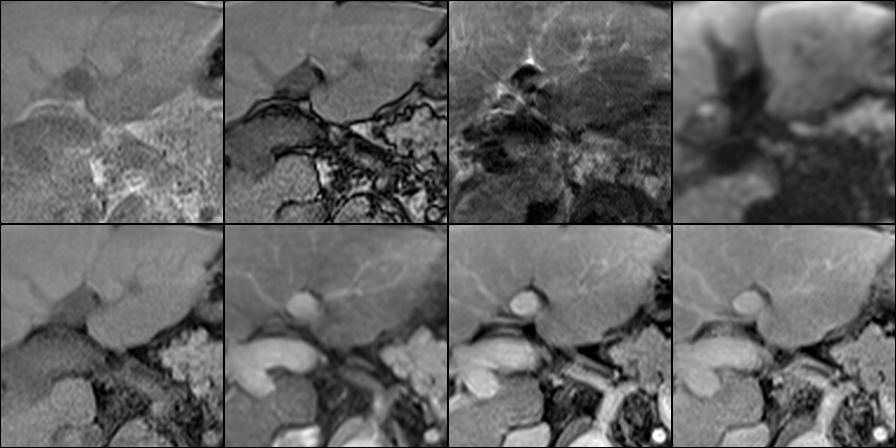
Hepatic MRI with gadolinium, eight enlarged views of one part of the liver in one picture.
Top row, left to right: in-phase T1; opposed-phase T1; fat-suppressed T2; high-b DWI. Bottom row: pre-contrast T1; arterial phase; portal venous phase; delayed phase.
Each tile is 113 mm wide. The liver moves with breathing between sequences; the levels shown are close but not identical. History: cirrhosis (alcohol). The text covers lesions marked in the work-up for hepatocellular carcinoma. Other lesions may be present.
- Findings: There is a 1.6 cm segment III lesion. It is slightly brighter than the liver on T2. It is mildly hyperintense on high b-value diffusion. It is about isointense to the liver on pre-contrast T1. It enhances more than the liver in the arterial phase. It shows no washout in the portal venous phase and shows no capsule. It shows no washout in the delayed phase.
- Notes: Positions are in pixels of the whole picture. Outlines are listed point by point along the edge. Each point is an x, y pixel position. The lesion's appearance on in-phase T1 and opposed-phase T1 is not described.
- Position: Outline of the lesion on the portal venous phase tile: (553, 278) (561, 278) (571, 288) (571, 297) (563, 303) (554, 303) (549, 300) (544, 291) (544, 285).
- Impression: 1.6 cm segment III lesion. LI-RADS category LR-4 (probably HCC). The major features alone give LR-3; ancillary features allow a step up to LR-4. Biopsy: moderately differentiated hepatocellular carcinoma.